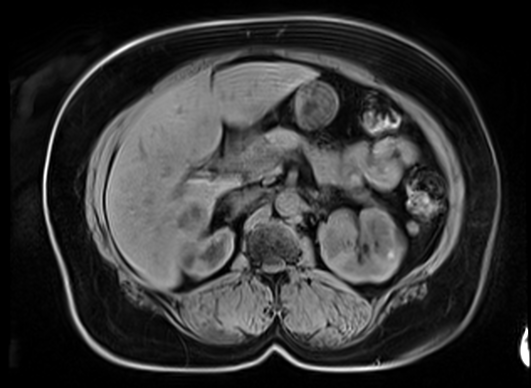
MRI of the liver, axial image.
Unenhanced T1 fat-sat.
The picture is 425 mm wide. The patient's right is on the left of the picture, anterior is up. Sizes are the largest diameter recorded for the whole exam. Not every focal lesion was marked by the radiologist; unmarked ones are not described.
Description: There is a lesion of 30 mm in segment VII. It is hypointense on pre-contrast T1.
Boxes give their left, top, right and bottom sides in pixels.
The lesion lies within left=180, top=207, right=209, bottom=238.
IMPRESSION: On the whole exam it was read as LR-5, definitely HCC. Biopsy: well differentiated hepatocellular carcinoma.